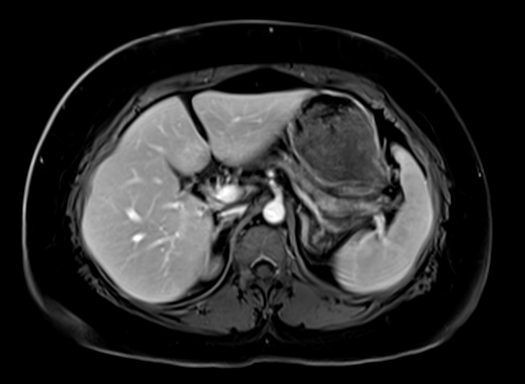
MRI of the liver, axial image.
Portal venous phase T1 with fat suppression.
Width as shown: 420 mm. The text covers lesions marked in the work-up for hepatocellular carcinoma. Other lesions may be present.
Lesion of 1.4 cm in segment 5. It is darker than the liver in the portal venous phase.
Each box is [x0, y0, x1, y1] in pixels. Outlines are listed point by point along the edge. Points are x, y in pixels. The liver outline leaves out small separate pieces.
Bounding box of the lesion: [197, 203, 209, 217].
The liver's border passes through 309,87 312,90 312,94 296,109 288,122 260,154 255,163 248,163 235,168 227,165 211,152 204,161 196,163 185,176 189,182 204,182 217,194 227,199 227,201 217,220 214,241 207,253 199,261 198,272 194,283 184,296 171,303 149,303 146,301 140,301 127,293 105,271 99,262 97,255 90,248 85,238 84,210 87,197 89,195 90,179 100,165 115,150 136,119 166,97 186,97 191,101 192,95 195,92 247,94 250,92 289,92 291,90 301,90.